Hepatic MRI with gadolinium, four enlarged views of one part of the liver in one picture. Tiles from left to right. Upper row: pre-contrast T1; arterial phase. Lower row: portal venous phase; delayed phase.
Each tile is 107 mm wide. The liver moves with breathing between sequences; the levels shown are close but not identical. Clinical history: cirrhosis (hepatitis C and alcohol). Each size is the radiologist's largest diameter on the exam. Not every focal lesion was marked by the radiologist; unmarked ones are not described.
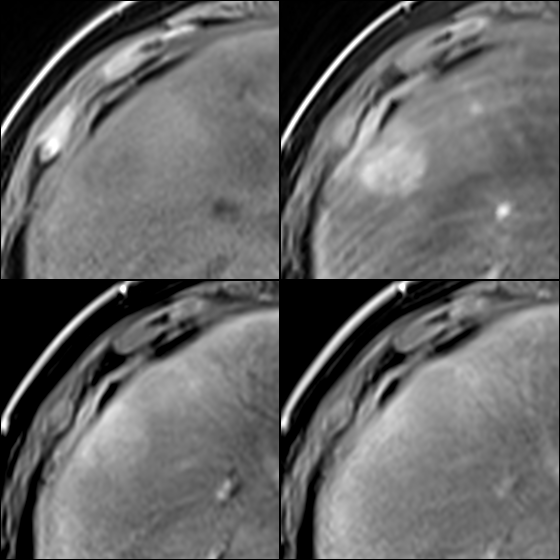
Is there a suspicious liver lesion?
This image shows a 3.5 cm segment VIII observation. It has nearly the same signal as the liver on pre-contrast T1. It is hyperenhancing in the arterial phase. It is brighter than the liver in the portal venous phase and has no enhancing capsule. It is brighter than the liver in the delayed phase. Washout was recorded for this lesion but is not obvious on these views.
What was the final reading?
3.5 cm observation in segment VIII. Major LI-RADS features recorded: arterial phase hyperenhancement and washout. Further features on the exam: fat in the lesion. LR-5 (definitely HCC). Biopsy showed well differentiated hepatocellular carcinoma.